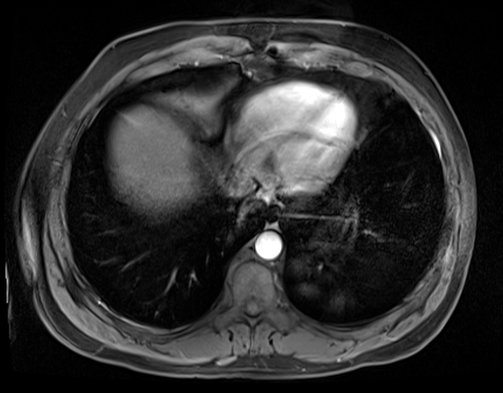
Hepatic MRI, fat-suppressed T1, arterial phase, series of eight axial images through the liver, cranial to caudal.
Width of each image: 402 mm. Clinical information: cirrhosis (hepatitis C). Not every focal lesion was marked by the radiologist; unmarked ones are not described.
Image 1
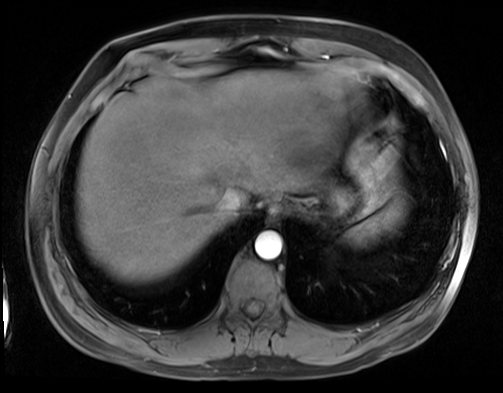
Image 2
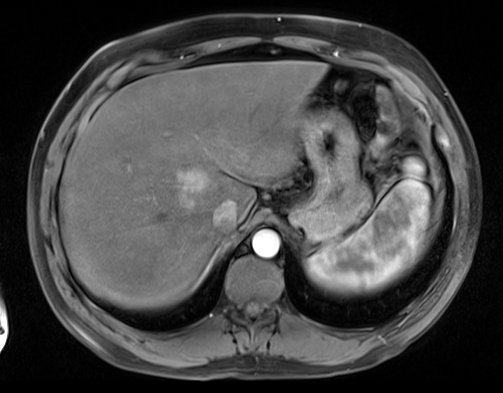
Image 3: A 70 mm mass in segment 1 shows arterial phase hyperenhancement.
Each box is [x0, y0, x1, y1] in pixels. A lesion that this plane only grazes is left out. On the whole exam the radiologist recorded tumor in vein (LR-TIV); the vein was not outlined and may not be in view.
The mass in segment 1 lies within [174, 167, 209, 210].
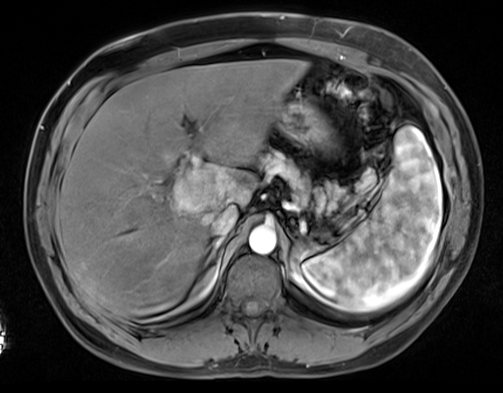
Image 4: A 19 mm segment 7 nodule is hyperintense in the arterial phase. Position of the nodule in segment 7: [72, 262, 85, 283]. The mass in segment 1 is seen again. Bounding box of the mass in segment 1: [174, 164, 250, 225].
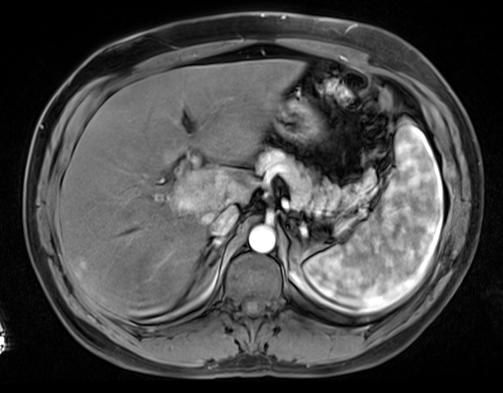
Image 5: The nodule in segment 7 is seen again. Position of the nodule in segment 7: [72, 257, 85, 281]. The mass in segment 1 is seen again. Bounding box of the mass in segment 1: [169, 168, 249, 224].
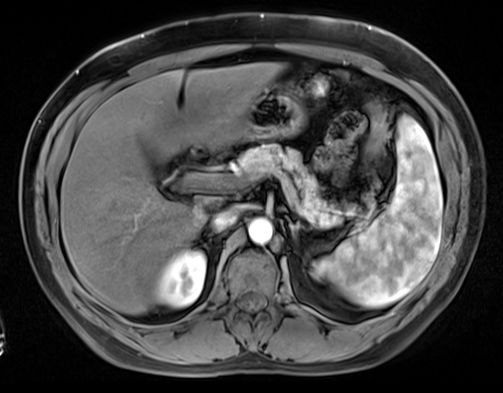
Image 6
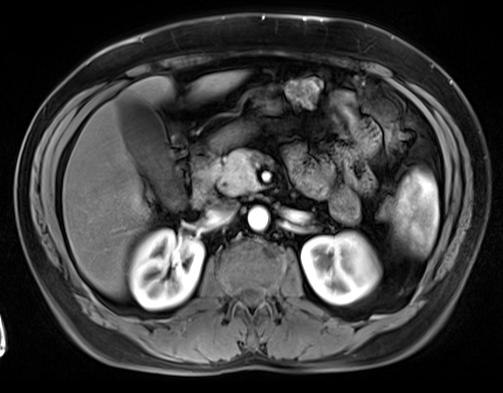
Image 7
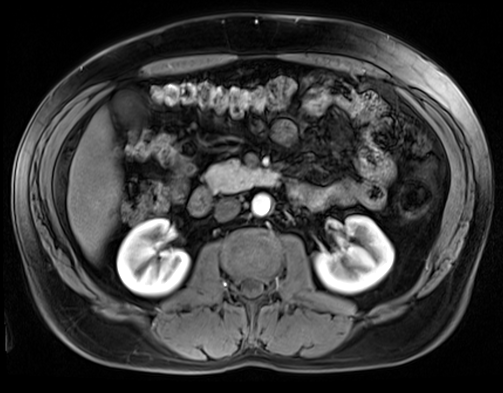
Image 8
- Findings: The 22 mm segment 8 nodule cannot be told from the liver in the arterial phase. The 24 mm segment 5 nodule has no correlate in the arterial phase.
- Impression: Marked on the whole exam (four): 22 mm nodule in segment 8, LR-3, biopsy-proven dysplastic nodule; nodule of 24 mm in segment 5, LR-3, presumed dysplastic nodule; 19 mm segment 7 nodule, LR-5, biopsy-proven HCC; mass of 70 mm in segment 1, recorded as HCC. Multiple tumors, beyond early stage by the Barcelona criteria. The radiologist recorded mild cirrhotic distortion.